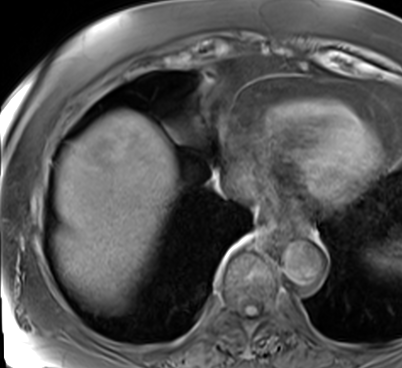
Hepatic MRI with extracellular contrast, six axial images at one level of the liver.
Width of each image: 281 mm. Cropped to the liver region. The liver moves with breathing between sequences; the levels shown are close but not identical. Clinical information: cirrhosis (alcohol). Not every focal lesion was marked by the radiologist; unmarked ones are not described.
(1/6) Fat-suppressed T1 before contrast. A mass of 5.7 cm in segment VIII has nearly the same signal as the liver on pre-contrast T1.
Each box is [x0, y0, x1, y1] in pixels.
The mass lies within [86, 118, 137, 166].
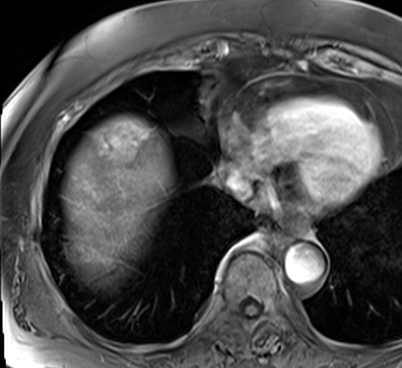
(2/6) T1 fat-sat after contrast, arterial phase. The mass enhances more than the liver in the arterial phase. Bounding box of the mass: [92, 120, 147, 163].
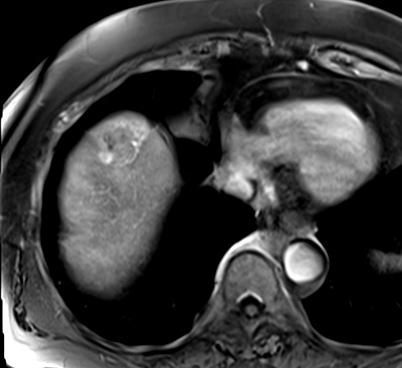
(3/6) Fat-suppressed T1, portal venous phase. The mass is about isointense to the liver in the portal venous phase. Position of the mass: [87, 116, 146, 164].
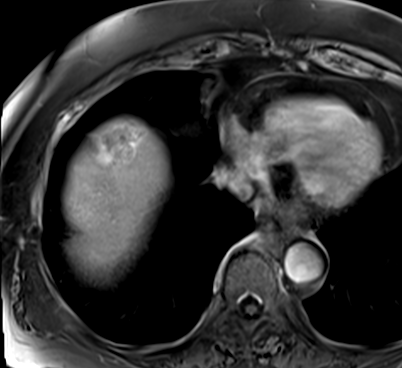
(4/6) T1 fat-sat after contrast, delayed phase. The mass has nearly the same signal as the liver in the delayed phase. Position of the mass: [92, 120, 146, 164].
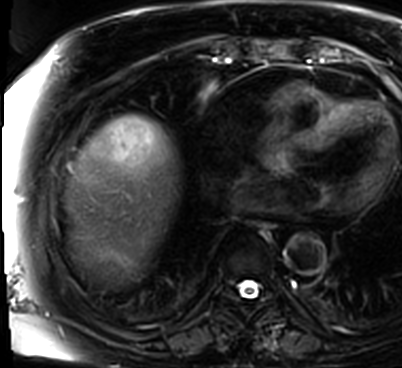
(5/6) Fat-suppressed T2. The mass has high signal on T2. Bounding box of the mass: [89, 115, 152, 168].
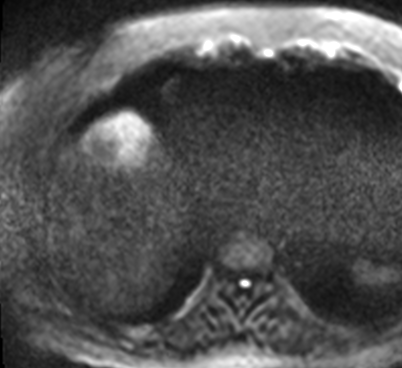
(6/6) Diffusion-weighted, high b-value (b = 800). The mass is hyperintense on high b-value diffusion. Bounding box of the mass: [82, 109, 150, 169].
- Findings: An enhancing capsule was recorded for this lesion. Washout was recorded for this lesion and is subtle at most on these images.
- Impression: Mass of 5.7 cm in segment VIII. Major LI-RADS features recorded: arterial phase hyperenhancement, washout and an enhancing capsule. Also recorded: mosaic architecture and fat in the lesion. LR-5, definitely HCC. HCC by imaging criteria.